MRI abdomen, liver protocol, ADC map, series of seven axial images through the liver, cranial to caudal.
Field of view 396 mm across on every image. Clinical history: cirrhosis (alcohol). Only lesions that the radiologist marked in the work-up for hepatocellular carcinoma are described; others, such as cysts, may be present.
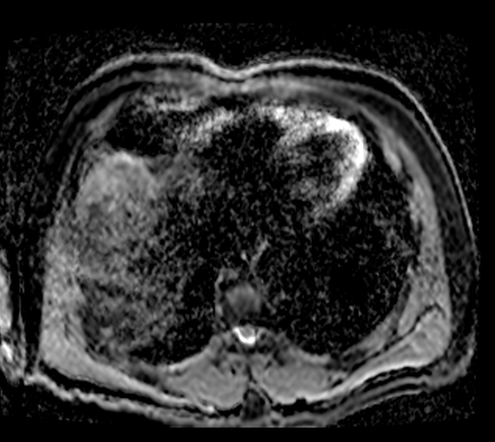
Image 1 of 7
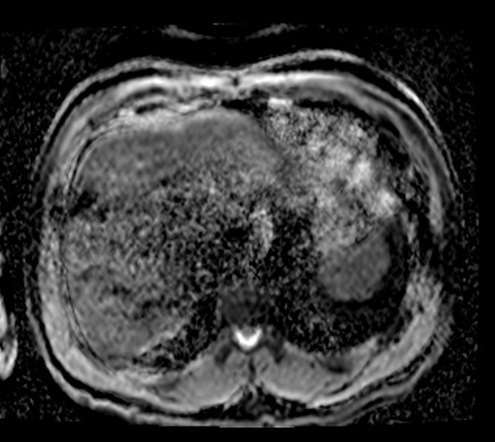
Image 2 of 7
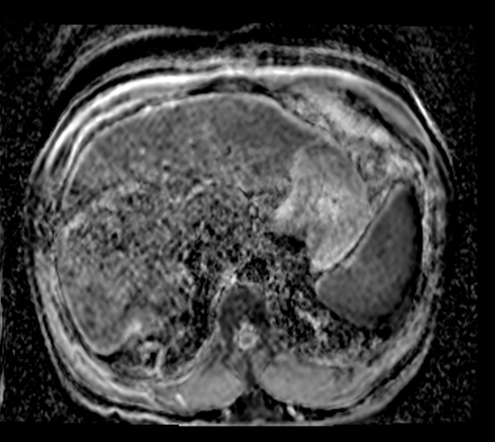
Image 3 of 7
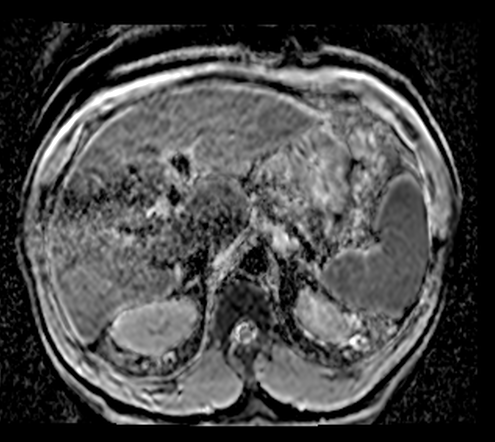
Image 4 of 7
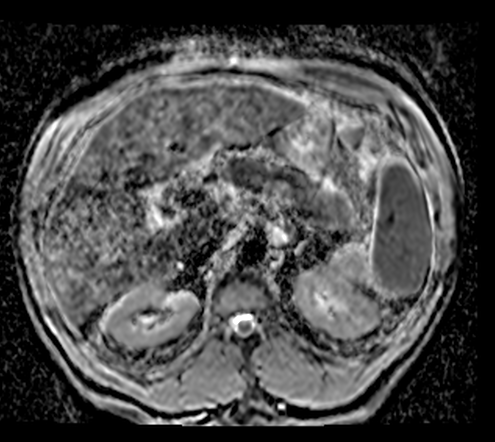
Image 5 of 7
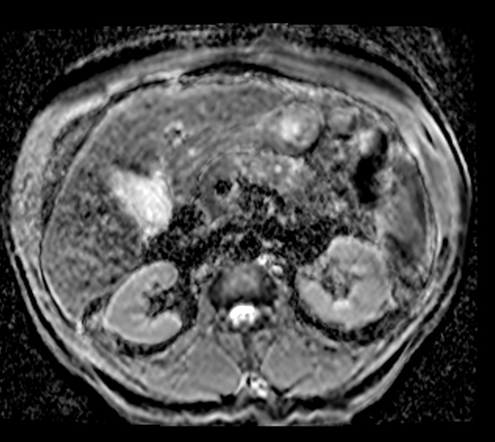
Image 6 of 7
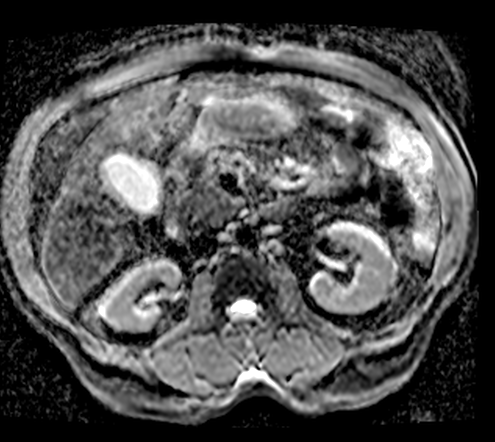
Image 7 of 7
IMPRESSION: This patient had no HCC.